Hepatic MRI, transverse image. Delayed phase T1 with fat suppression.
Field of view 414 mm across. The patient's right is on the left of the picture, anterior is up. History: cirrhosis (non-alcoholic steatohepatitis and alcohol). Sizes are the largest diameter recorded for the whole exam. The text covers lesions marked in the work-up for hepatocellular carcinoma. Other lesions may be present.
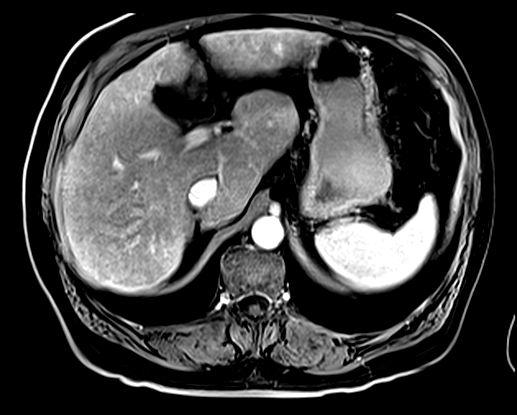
There is a 12 mm lesion in segment 3. It is brighter than the liver in the delayed phase and has no enhancing capsule. This slice passes off its center. The radiologist also recorded washout in the delayed phase, which is hard to see on this image.
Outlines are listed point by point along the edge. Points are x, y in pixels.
The outline of the lesion runs through 273,44 278,45 281,55 276,53 272,47.